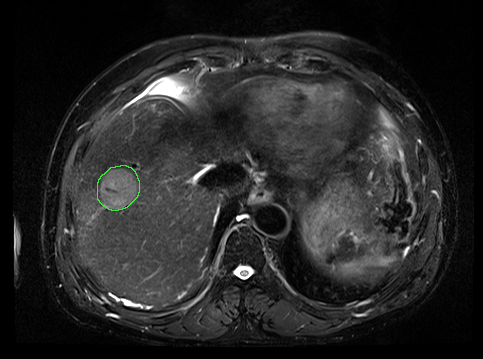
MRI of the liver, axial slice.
T2 with fat suppression.
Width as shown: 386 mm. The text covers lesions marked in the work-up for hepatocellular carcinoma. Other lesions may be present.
There is a 3.7 cm observation in segment 8. It is brighter than the liver on T2.
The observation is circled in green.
Reading of the full exam: LI-RADS LR-5. Biopsy showed moderately differentiated hepatocellular carcinoma.